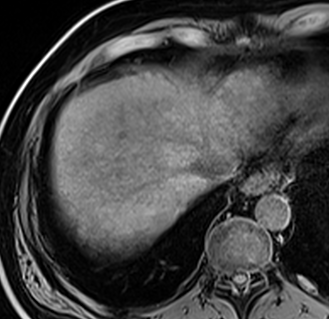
Hepatic MRI with gadolinium, seven matched axial images.
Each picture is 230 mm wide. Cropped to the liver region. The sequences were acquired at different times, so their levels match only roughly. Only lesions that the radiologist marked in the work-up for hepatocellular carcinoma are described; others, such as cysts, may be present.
Image 1 of 7: Unenhanced T1 fat-sat. A 9 mm segment VIII nodule is hyperintense on pre-contrast T1.
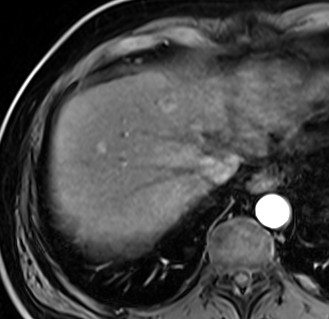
Image 2 of 7: Arterial phase T1 with fat suppression. The nodule in segment VIII shows arterial phase hyperenhancement.
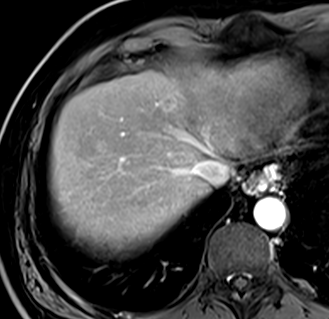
Image 3 of 7: Fat-suppressed T1, portal venous phase. The nodule in segment VIII does not wash out in the portal venous phase and has no enhancing capsule.
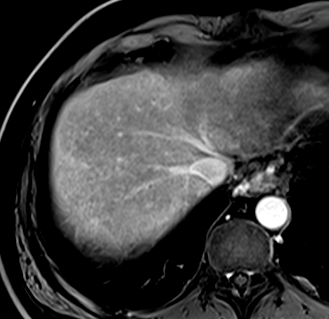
Image 4 of 7: Delayed phase T1 with fat suppression. The nodule in segment VIII is not visible in the delayed phase.
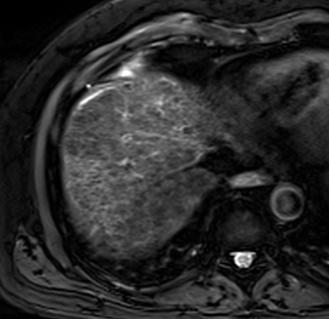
Image 5 of 7: T2 fat-sat. The nodule in segment VIII cannot be told from the liver on T2.
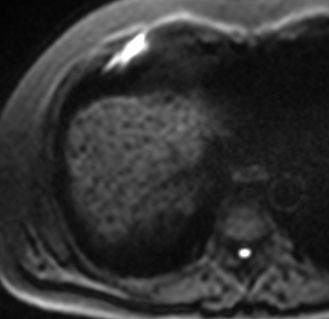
Image 6 of 7: Diffusion-weighted, high b-value, b800. The nodule in segment VIII is not visible on high b-value diffusion.
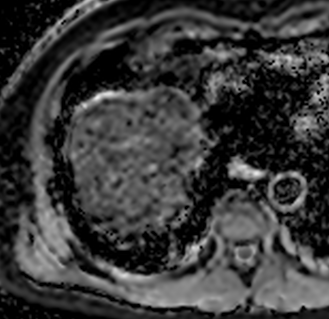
Image 7 of 7: ADC map. The nodule in segment VIII has no correlate on the ADC map.
FINDINGS: No restricted diffusion is seen.
Conclusion: Nodule of 9 mm in segment VIII. Major LI-RADS features recorded: arterial phase hyperenhancement. LR-3 (intermediate probability of malignancy). Recorded as a presumed dysplastic nodule; not diagnosed as HCC. Another marked finding is a 12 mm nodule in segment IV (LR-5, HCC by imaging).